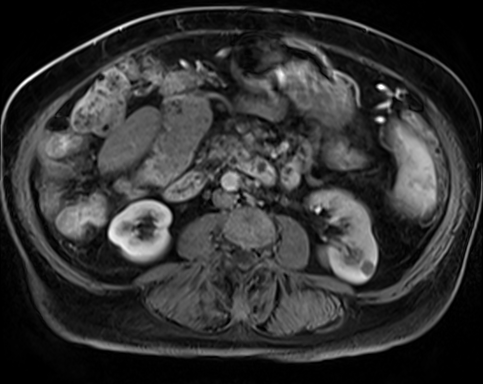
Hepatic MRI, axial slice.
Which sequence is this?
Arterial phase T1 with fat suppression.
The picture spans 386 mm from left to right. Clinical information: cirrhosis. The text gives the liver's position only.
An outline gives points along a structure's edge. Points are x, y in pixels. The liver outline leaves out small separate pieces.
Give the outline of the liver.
The outline of the liver runs through (144, 110) (153, 110) (156, 113) (156, 123) (152, 135) (139, 154) (125, 164) (111, 170) (104, 171) (100, 166) (100, 156) (108, 141) (135, 115).